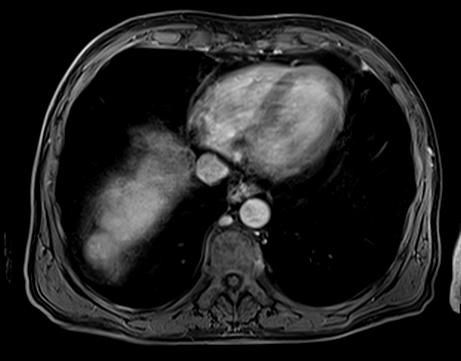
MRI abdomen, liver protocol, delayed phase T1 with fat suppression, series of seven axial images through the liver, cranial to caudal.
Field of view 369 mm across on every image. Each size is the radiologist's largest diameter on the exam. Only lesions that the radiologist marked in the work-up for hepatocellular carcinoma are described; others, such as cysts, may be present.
(1/7)
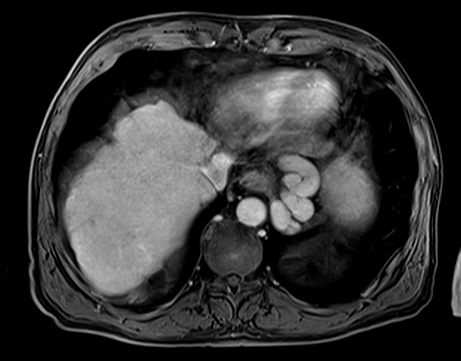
(2/7)
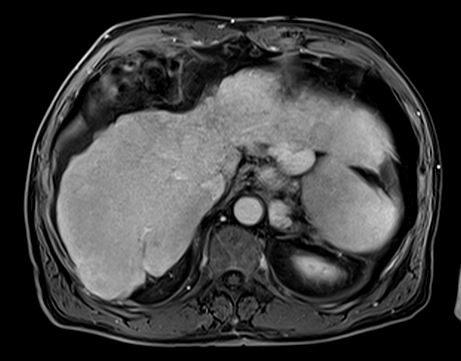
(3/7)
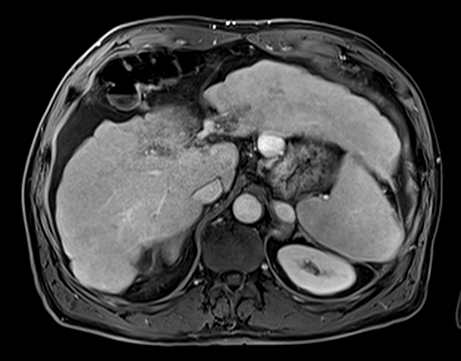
(4/7)
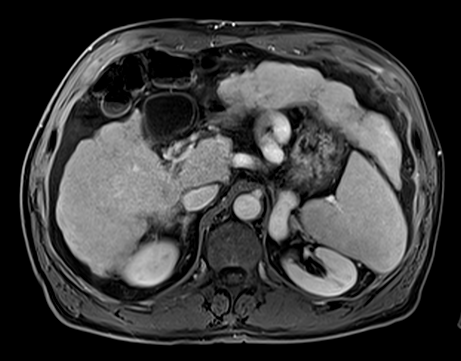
(5/7)
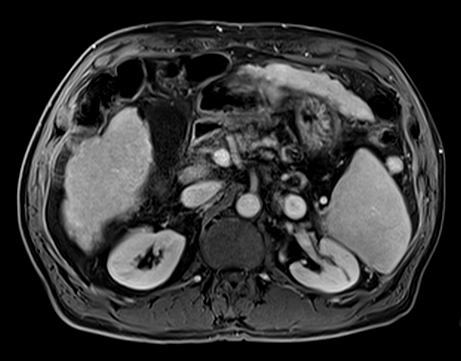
(6/7)
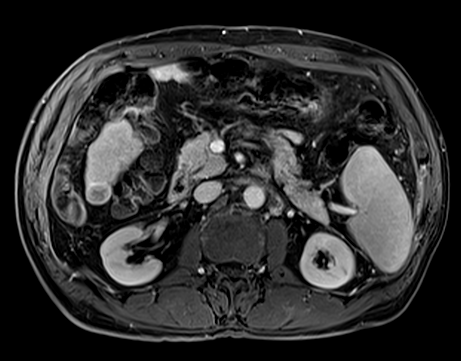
(7/7) A 23 mm segment 6 observation is darker than the liver in the delayed phase (washout).
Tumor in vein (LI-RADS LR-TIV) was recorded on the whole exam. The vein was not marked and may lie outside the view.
{"findings": "The 16 mm segment 7 observation is not visible in the delayed phase.", "impression": "Marked on the whole exam (two): 23 mm segment 6 observation, recorded as HCC; observation of 16 mm in segment 7, LR-3, presumed dysplastic nodule. Single tumor, early stage by the Barcelona criteria. Known cirrhosis. Background liver as recorded for the exam: extensive cirrhotic distortion and varices as a sign of portal hypertension."}